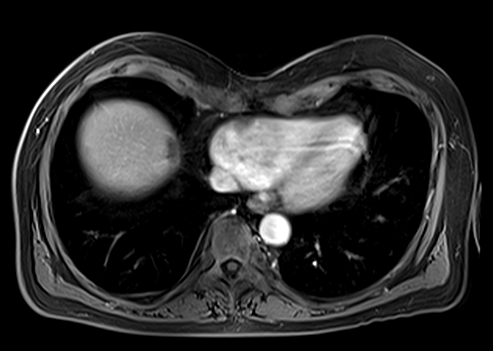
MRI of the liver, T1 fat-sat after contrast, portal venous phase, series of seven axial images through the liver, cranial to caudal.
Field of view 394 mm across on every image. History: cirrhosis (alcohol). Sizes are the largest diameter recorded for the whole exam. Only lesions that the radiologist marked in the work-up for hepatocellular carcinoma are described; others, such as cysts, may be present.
Image 1
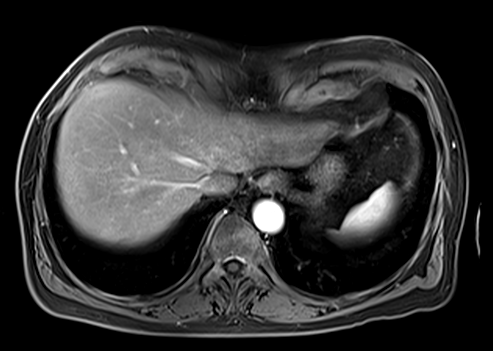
Image 2: A 30 mm mass in segment VII is about isointense to the liver in the portal venous phase.
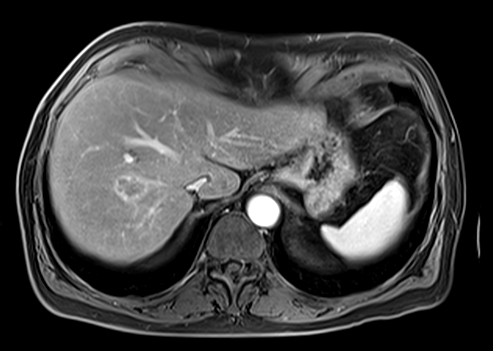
Image 3: The mass is seen again.
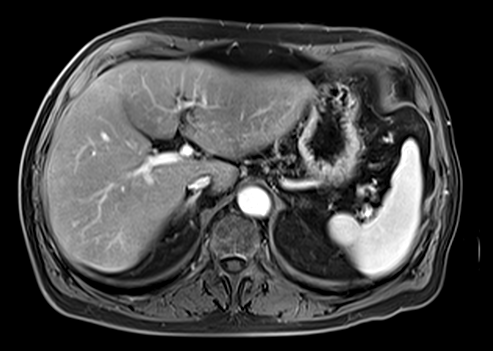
Image 4
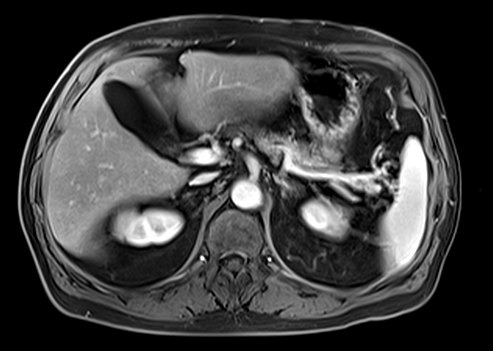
Image 5
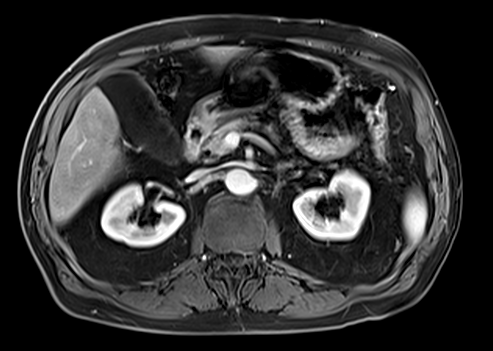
Image 6
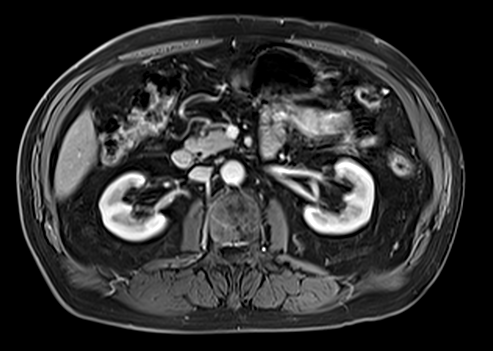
Image 7
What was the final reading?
One lesion marked on this exam: mass of 30 mm in segment VII, LR-5, biopsy-proven HCC. Recorded pattern: single tumor; Barcelona criteria: early stage. Background liver as recorded for the exam: no cirrhotic distortion.